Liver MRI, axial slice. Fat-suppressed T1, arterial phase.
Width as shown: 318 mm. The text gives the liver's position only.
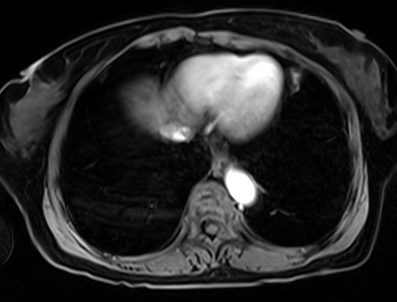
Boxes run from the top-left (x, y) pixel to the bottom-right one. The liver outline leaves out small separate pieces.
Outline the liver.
Bounding box of the liver: (138, 86) to (167, 130).